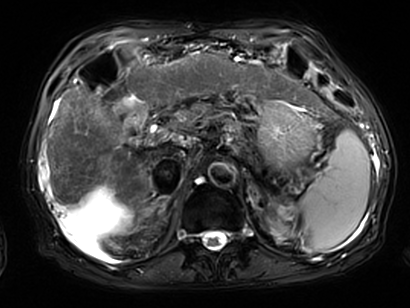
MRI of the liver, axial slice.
Fat-suppressed T2.
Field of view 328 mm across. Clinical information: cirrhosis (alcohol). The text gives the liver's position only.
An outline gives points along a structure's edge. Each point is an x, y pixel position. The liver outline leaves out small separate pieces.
The liver's border passes through 77,89 81,89 89,93 109,111 120,130 120,135 125,145 126,153 141,166 141,171 143,173 143,189 131,203 124,202 118,191 109,184 99,184 95,187 88,188 73,197 63,197 54,193 54,179 51,171 52,131 62,113 62,105 66,95 74,93. Another part of it: 197,57 217,58 219,60 231,61 241,67 255,67 266,72 271,72 292,84 303,87 312,95 316,96 321,104 331,113 339,115 331,115 329,113 322,112 307,104 296,104 281,95 269,95 265,97 257,92 238,91 235,89 219,89 217,91 212,91 207,95 187,95 174,100 166,98 158,101 147,100 136,95 131,78 132,73 161,72 170,67 184,64.